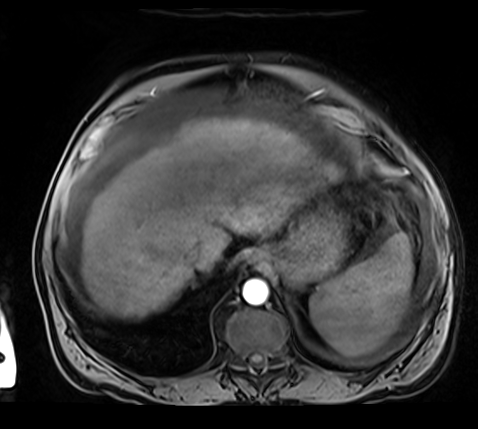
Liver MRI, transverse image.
T1 fat-sat after contrast, arterial phase.
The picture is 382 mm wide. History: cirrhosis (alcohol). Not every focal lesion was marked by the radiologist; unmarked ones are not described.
There is a nodule of 1.5 cm in segment VII. It is about isointense to the liver in the arterial phase. The radiologist also recorded arterial phase hyperenhancement, which is hard to see on this image.
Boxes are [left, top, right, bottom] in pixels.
The nodule lies within [139, 254, 153, 267]. Reading of the full exam: LR-5, definitely HCC. Biopsy: moderately differentiated hepatocellular carcinoma.